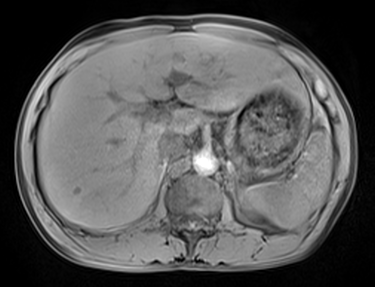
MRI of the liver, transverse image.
Unenhanced T1 fat-sat.
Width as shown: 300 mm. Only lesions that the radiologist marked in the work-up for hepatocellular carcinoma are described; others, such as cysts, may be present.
A 1.2 cm lesion in segment 2 is seen. It is darker than the liver on pre-contrast T1. 1.8 cm segment 2 lesion. It is about isointense to the liver on pre-contrast T1. It is cut away from its widest part here.
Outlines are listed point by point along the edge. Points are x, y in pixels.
The outline of the 12 mm lesion in segment 2 runs through 175,53 180,53 184,57 184,61 176,62 173,57. Outline of the 18 mm lesion in segment 2: 203,53 208,53 211,58 211,61 208,64 202,64 200,62 200,56. Whole exam. The 12 mm lesion in segment 2: LR-5, HCC by imaging. The 18 mm lesion in segment 2: LR-5, HCC by imaging.